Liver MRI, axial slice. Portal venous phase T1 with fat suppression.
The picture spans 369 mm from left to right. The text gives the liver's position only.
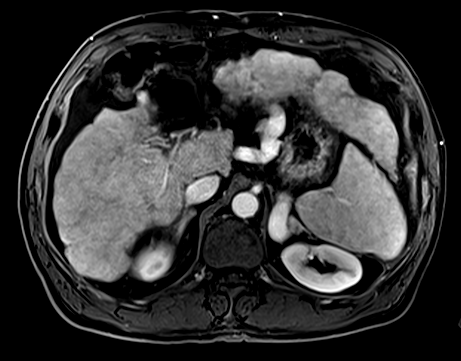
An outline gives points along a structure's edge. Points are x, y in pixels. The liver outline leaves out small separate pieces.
The liver's border passes through (138, 108) (144, 111) (149, 118) (135, 132) (135, 142) (147, 149) (157, 149) (171, 163) (173, 163) (178, 157) (179, 147) (183, 143) (191, 142) (204, 134) (229, 132) (230, 139) (227, 173) (225, 174) (218, 169) (212, 169) (210, 171) (191, 174) (181, 190) (180, 206) (174, 218) (165, 224) (148, 224) (139, 230) (135, 234) (132, 242) (123, 249) (123, 255) (129, 261) (129, 264) (122, 272) (110, 279) (90, 273) (83, 273) (71, 261) (68, 255) (69, 244) (62, 236) (61, 228) (56, 218) (56, 179) (65, 158) (75, 141) (102, 112) (110, 111) (117, 112) (119, 114) (127, 114). A separate part of the liver in this plane: (260, 51) (276, 51) (278, 53) (289, 54) (291, 56) (311, 60) (320, 72) (334, 72) (345, 77) (349, 87) (356, 96) (377, 105) (386, 106) (395, 127) (395, 179) (381, 163) (372, 157) (372, 152) (369, 151) (365, 144) (360, 140) (353, 138) (345, 131) (338, 130) (329, 123) (319, 110) (309, 92) (275, 96) (273, 98) (258, 98) (256, 96) (236, 95) (216, 84) (219, 71) (231, 65) (237, 65) (246, 59) (253, 60).